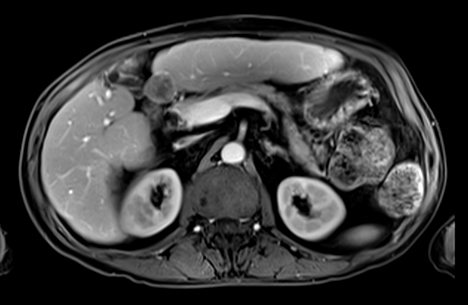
Hepatic MRI, axial image.
T1 fat-sat after contrast, portal venous phase.
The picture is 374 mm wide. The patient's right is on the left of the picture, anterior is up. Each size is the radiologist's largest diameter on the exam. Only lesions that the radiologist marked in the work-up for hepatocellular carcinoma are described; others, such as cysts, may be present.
26 mm segment III lesion. It washes out in the portal venous phase. An enhancing capsule in the portal venous phase was recorded for this lesion.